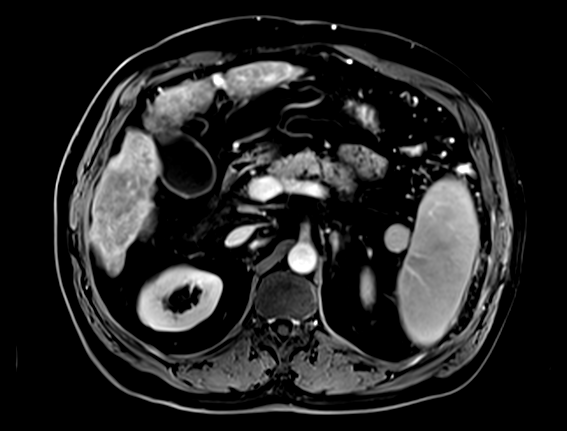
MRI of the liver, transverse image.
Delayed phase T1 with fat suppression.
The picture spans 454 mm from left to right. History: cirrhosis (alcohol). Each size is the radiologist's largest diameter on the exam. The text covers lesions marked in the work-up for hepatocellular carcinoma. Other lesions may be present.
48 mm lesion in segment 5. It is brighter than the liver in the delayed phase. The radiologist also recorded an enhancing capsule in the delayed phase. Washout in the delayed phase was recorded for this lesion but is not obvious on this image. On the whole exam it was read as LR-5 (definitely HCC). Biopsy showed well differentiated hepatocellular carcinoma.